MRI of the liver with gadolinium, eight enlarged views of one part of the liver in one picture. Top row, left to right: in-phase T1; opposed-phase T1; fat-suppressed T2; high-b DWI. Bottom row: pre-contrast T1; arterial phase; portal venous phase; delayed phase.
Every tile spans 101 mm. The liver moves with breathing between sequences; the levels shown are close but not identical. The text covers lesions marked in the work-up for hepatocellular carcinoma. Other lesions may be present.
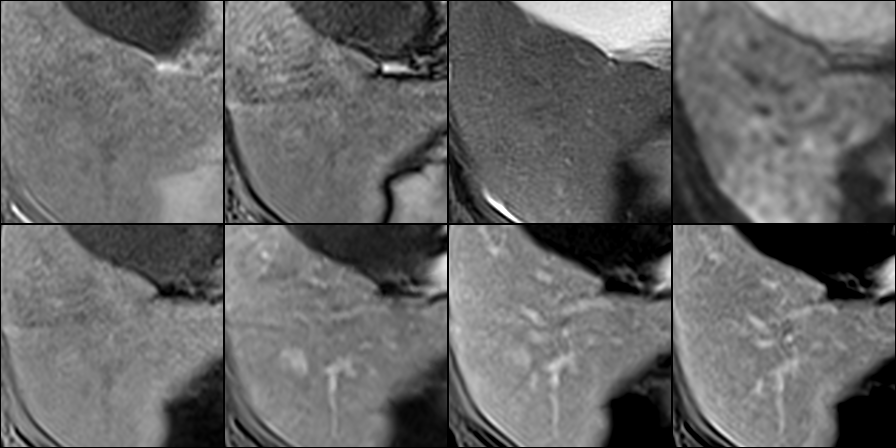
Findings: This image shows a 21 mm segment 6 lesion. It has nearly the same signal as the liver on pre-contrast T1. It shows arterial phase hyperenhancement. It does not wash out in the portal venous phase and has no enhancing capsule. It has no correlate on T2, on high b-value diffusion or in the delayed phase.
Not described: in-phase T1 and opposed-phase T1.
Conclusion: 21 mm lesion in segment 6. LR-3 (intermediate probability of malignancy). The major features alone would give LR-4; the radiologist chose one step lower. The radiologist's working diagnosis was a dysplastic nodule.